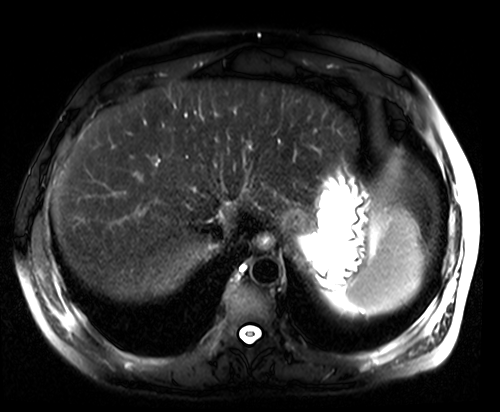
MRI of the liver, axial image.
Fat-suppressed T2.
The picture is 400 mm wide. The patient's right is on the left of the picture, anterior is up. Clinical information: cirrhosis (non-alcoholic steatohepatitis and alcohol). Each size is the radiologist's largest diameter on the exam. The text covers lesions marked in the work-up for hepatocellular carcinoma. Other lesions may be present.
Findings: A 28 mm lesion in segment 2 is seen. It has high signal on T2.
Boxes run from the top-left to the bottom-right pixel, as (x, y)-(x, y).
Bounding box of the lesion: (282, 209)-(309, 231).
IMPRESSION: With all sequences, the radiologist's category is LI-RADS category LR-5 (definitely HCC). Diagnosed as hepatocellular carcinoma on imaging.